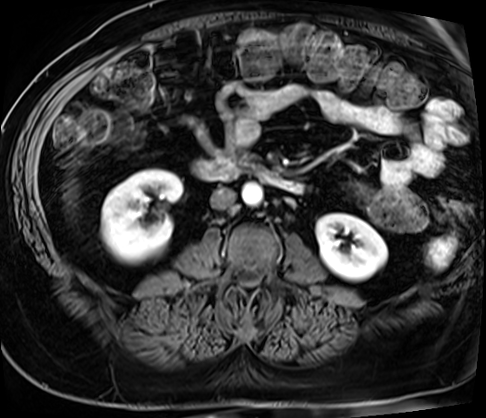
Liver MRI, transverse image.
T1 fat-sat after contrast, arterial phase.
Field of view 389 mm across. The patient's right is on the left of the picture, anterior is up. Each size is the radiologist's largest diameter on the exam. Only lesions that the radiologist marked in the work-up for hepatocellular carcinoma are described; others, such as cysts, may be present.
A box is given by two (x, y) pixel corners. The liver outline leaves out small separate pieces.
Bounding box of the liver: (64, 174)-(77, 212).